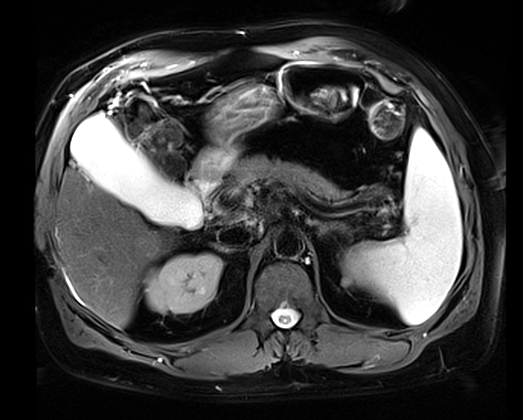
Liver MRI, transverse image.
T2 with fat suppression.
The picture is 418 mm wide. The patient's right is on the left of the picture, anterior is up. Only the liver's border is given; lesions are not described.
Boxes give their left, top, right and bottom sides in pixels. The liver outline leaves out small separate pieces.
The liver lies within left=57, top=170, right=165, bottom=324.